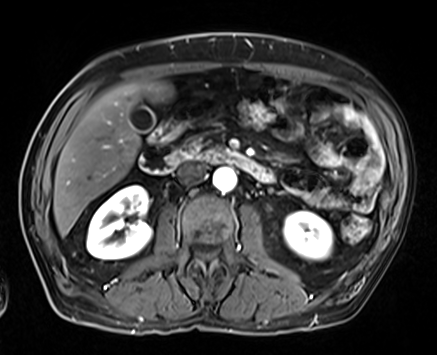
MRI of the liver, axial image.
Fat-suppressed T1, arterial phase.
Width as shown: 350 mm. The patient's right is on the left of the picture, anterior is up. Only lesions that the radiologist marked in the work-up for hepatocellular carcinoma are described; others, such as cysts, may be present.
IMPRESSION: No hepatocellular carcinoma was diagnosed in this patient. Chronic liver disease without cirrhosis.
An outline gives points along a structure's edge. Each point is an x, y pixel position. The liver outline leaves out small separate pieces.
The liver's border passes through 137,81 158,81 167,86 172,92 161,99 153,99 144,94 139,96 126,115 128,122 137,135 137,150 133,161 126,171 86,201 68,225 66,233 63,234 54,205 54,197 58,167 65,150 84,120 107,94 125,84.